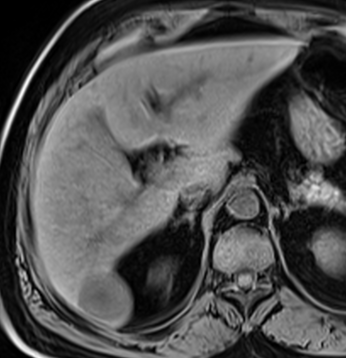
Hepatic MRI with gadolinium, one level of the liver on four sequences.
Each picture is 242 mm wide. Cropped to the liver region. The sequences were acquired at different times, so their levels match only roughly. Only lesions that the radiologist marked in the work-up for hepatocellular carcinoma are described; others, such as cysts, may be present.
Image 1: Fat-suppressed T1 before contrast. A 50 mm lesion in segments VI and VII is darker than the liver on pre-contrast T1.
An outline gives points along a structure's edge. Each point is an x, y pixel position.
The outline of the lesion runs through (100, 274) (108, 274) (120, 281) (129, 295) (129, 315) (124, 320) (115, 324) (110, 324) (91, 317) (77, 301) (77, 293) (81, 282).
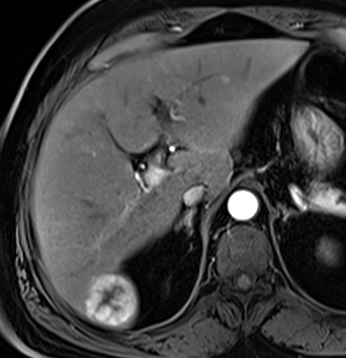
Image 2: Fat-suppressed T1, arterial phase. The lesion shows arterial phase hyperenhancement. The outline of the lesion runs through (98, 276) (122, 276) (130, 283) (136, 305) (134, 312) (122, 324) (105, 326) (93, 320) (86, 309) (86, 300) (90, 297) (89, 286).
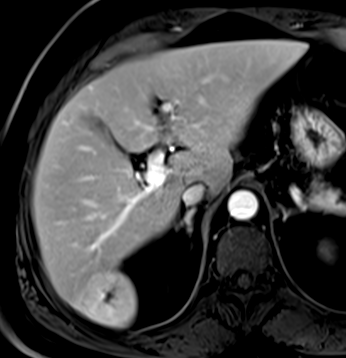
Image 3: Fat-suppressed T1, portal venous phase. The lesion stays brighter than the liver in the portal venous phase (no washout). The outline of the lesion runs through (99, 276) (122, 279) (135, 294) (136, 315) (134, 320) (128, 326) (109, 326) (103, 324) (95, 319) (84, 307) (84, 298) (86, 296) (87, 288).
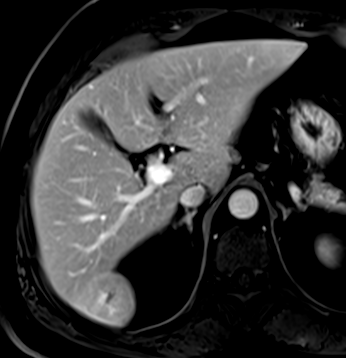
Image 4: Delayed phase T1 with fat suppression. The lesion does not wash out in the delayed phase. Outline of the lesion: (99, 276) (117, 276) (125, 279) (129, 283) (134, 298) (136, 312) (127, 324) (108, 324) (94, 317) (87, 310) (89, 288) (94, 279).
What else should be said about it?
The radiologist also recorded an enhancing capsule.
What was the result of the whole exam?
Lesion of 50 mm in segments VI and VII. Further features on the exam: necrosis. LI-RADS LR-5. HCC by imaging criteria.